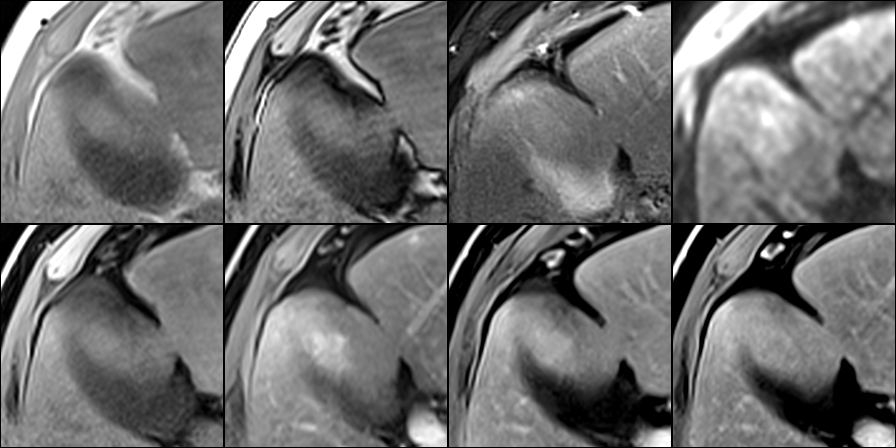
Liver MRI with extracellular contrast, eight enlarged views of one part of the liver in one picture.
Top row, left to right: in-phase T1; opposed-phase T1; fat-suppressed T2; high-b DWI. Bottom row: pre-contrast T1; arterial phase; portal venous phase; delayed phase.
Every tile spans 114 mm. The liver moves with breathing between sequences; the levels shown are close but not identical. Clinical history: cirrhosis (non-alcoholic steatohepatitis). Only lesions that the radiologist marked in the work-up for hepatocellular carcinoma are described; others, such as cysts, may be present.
Reading: There is a 32 mm mass in segment 4. It is mildly hyperintense on T2. It is mildly hyperintense on high b-value diffusion. It has nearly the same signal as the liver on pre-contrast T1. It shows arterial phase hyperenhancement. It remains hyperintense to the liver in the portal venous phase without washout. It is about isointense to the liver in the delayed phase. An enhancing capsule in the delayed phase was recorded for this lesion. Washout in the delayed phase was recorded for this lesion and is subtle at most on these views.
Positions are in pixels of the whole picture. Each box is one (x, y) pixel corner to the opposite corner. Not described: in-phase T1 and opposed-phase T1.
Position of the mass on the delayed phase tile: (757, 329) to (797, 371). Position of the mass on the high-b DWI tile: (760, 105) to (800, 154).
IMPRESSION: 32 mm mass in segment 4. Major features: arterial phase hyperenhancement, washout and an enhancing capsule. LR-5, definitely HCC. Diagnosed as hepatocellular carcinoma on imaging.